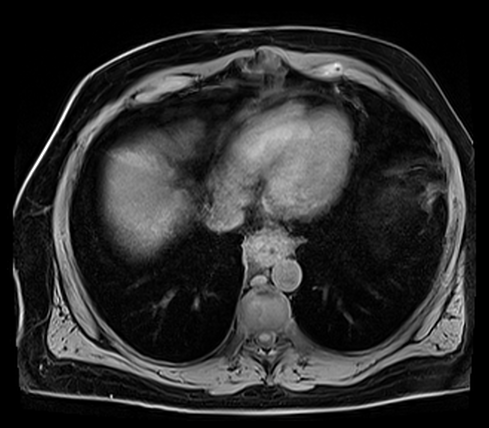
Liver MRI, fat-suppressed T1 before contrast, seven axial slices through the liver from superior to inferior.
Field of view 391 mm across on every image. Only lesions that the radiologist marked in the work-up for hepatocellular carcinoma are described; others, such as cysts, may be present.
Image 1 of 7
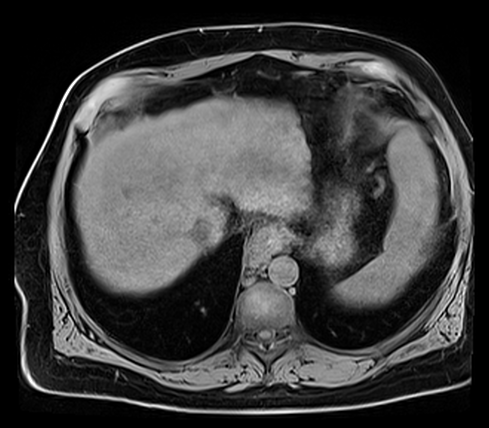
Image 2 of 7
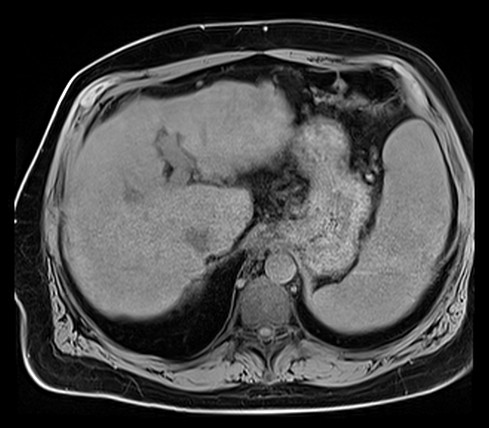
Image 3 of 7
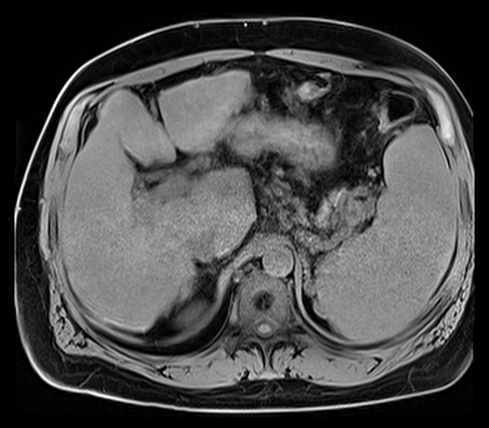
Image 4 of 7
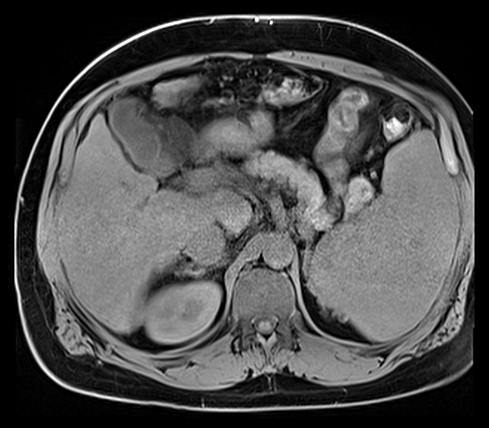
Image 5 of 7
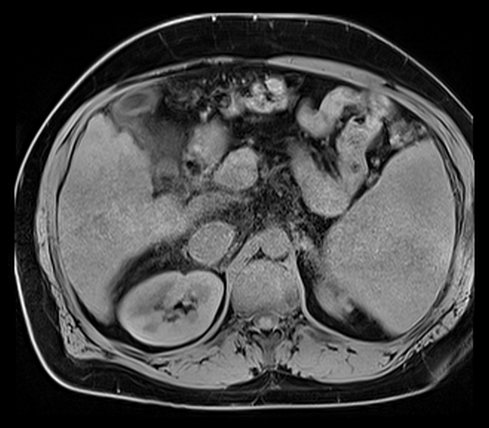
Image 6 of 7
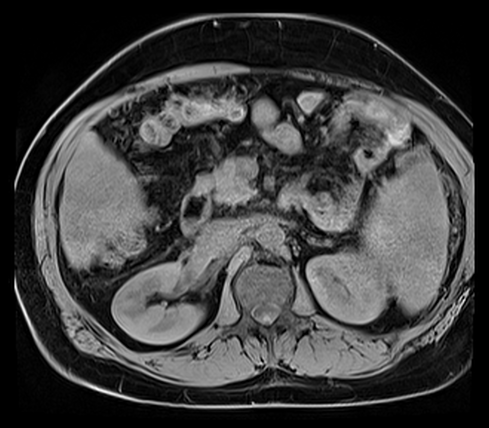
Image 7 of 7
- Impression: No HCC was found on this exam. Background: cirrhosis.